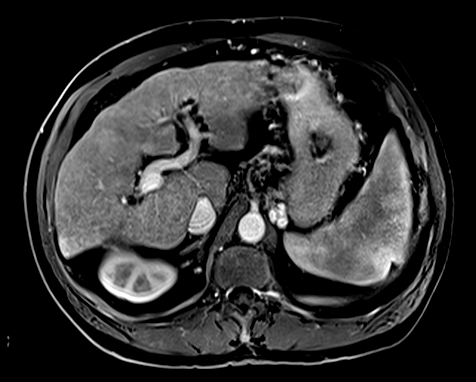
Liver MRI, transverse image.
Fat-suppressed T1, portal venous phase.
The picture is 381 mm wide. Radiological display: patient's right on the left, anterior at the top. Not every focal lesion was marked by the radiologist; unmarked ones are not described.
There is a 28 mm segment 8 lesion. It shows no washout in the portal venous phase. This slice passes off its center. An enhancing capsule in the portal venous phase was recorded for this lesion.
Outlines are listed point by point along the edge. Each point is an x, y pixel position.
The outline of the lesion runs through 104,132 112,132 117,137 120,143 120,149 116,154 107,153 99,149 99,135. With all sequences, the radiologist's category is LI-RADS category LR-5 (definitely HCC). HCC by imaging criteria.